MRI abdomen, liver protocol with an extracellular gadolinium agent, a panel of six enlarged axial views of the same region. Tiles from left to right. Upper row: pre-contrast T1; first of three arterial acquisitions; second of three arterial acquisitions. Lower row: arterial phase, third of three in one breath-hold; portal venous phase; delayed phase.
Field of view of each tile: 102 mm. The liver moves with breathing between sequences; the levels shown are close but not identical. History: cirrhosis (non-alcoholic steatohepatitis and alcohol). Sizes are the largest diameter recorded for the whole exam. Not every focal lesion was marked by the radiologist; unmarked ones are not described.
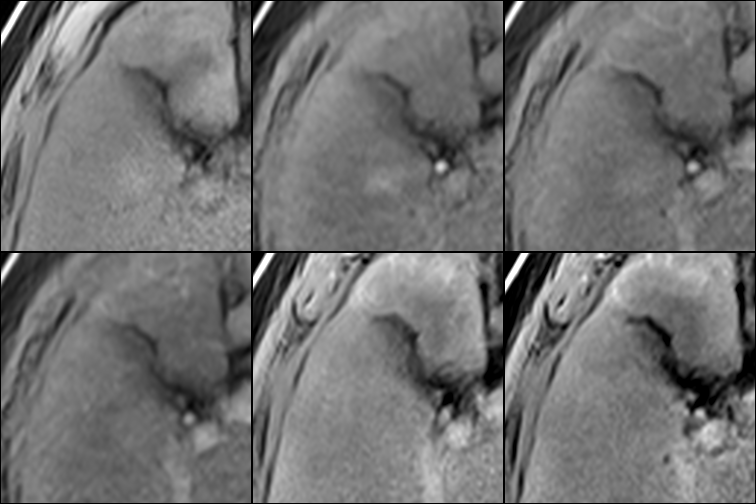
Reading: This image shows an 18 mm segment V nodule. It has high signal on pre-contrast T1. It is hyperintense in the arterial phase. It has no correlate in the portal venous phase or in the delayed phase.
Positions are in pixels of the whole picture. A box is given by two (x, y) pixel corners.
Position of the nodule on the pre-contrast T1 tile: (118, 159)-(155, 190). On the first arterial phase tile, the nodule lies within (375, 168)-(402, 189).
Conclusion: 18 mm segment V nodule. Major LI-RADS features recorded: arterial phase hyperenhancement. LR-3, intermediate probability of malignancy. Tissue diagnosis: well differentiated HCC.